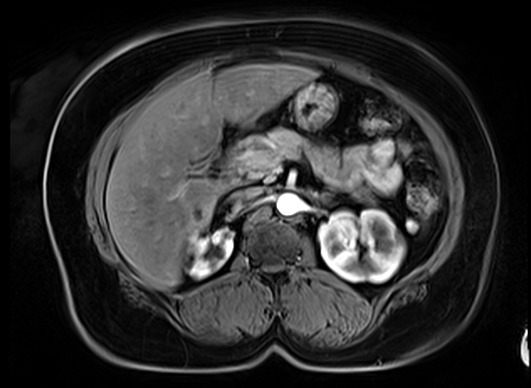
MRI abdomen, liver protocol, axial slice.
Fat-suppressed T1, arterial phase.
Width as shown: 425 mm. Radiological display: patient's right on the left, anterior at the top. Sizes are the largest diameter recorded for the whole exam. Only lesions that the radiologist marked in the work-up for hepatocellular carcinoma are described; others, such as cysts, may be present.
There is a mass of 30 mm in segment 7. It shows arterial phase hyperenhancement.
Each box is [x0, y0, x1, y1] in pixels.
The mass lies within [190, 198, 212, 227]. Reading of the full exam: LI-RADS LR-5. Biopsy showed well differentiated hepatocellular carcinoma.